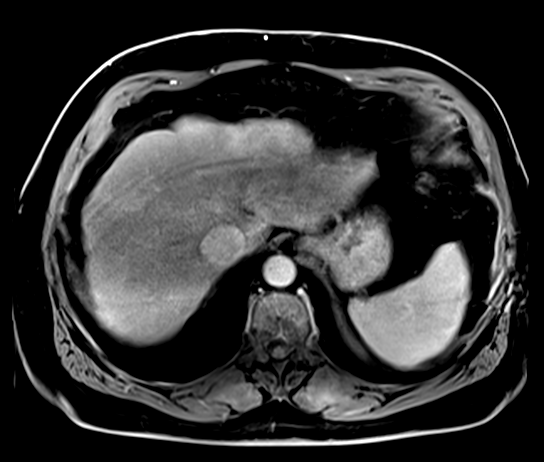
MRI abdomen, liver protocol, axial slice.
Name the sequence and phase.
T1 fat-sat after contrast, portal venous phase.
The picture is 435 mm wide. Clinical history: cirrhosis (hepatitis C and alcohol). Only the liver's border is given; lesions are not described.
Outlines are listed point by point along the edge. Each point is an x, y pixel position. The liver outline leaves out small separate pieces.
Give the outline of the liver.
Liver outline: 186,118 204,118 214,123 223,124 293,123 305,135 308,150 314,158 336,158 355,151 370,153 372,155 372,177 365,187 348,197 341,204 326,211 311,227 284,226 270,222 268,224 271,229 268,234 249,249 247,249 245,235 237,224 232,222 216,223 196,243 195,250 202,259 208,260 215,267 222,267 222,271 207,283 204,291 194,302 194,306 185,318 167,335 153,342 138,342 132,338 117,337 102,321 91,285 92,254 87,237 87,209 106,176 134,143 149,134 175,133 176,125.